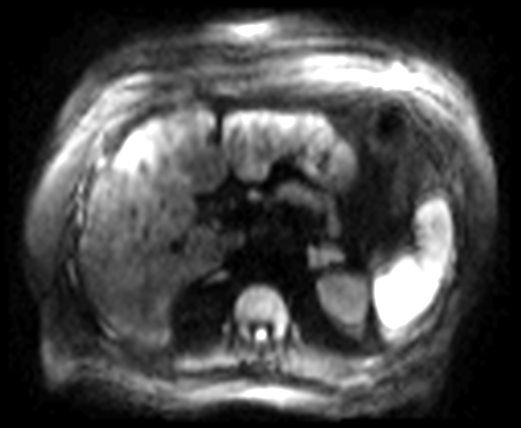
MRI of the liver, axial slice.
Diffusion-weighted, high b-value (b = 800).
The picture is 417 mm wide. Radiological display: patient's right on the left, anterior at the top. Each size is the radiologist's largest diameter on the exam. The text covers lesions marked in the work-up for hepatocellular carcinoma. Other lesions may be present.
Reading: This image shows a lesion of 2.5 cm in segment 3. It is slightly brighter than the liver on high b-value diffusion.